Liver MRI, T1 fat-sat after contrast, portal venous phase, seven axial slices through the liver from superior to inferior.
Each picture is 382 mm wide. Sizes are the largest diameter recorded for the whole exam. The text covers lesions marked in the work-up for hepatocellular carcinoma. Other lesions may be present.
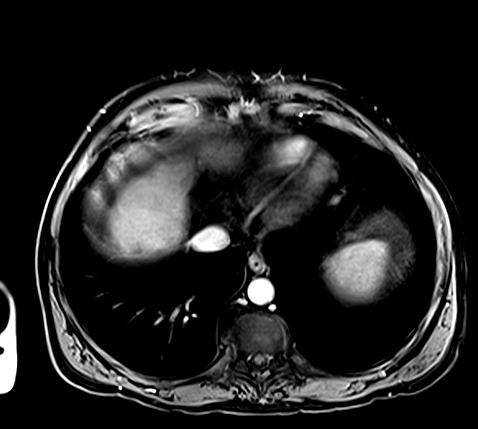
(1/7)
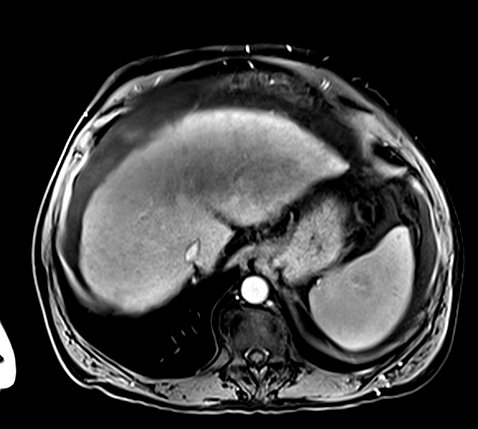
(2/7) A 15 mm lesion in segment VII has nearly the same signal as the liver in the portal venous phase.
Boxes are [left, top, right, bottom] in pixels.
Position of the lesion: [132, 243, 145, 254].
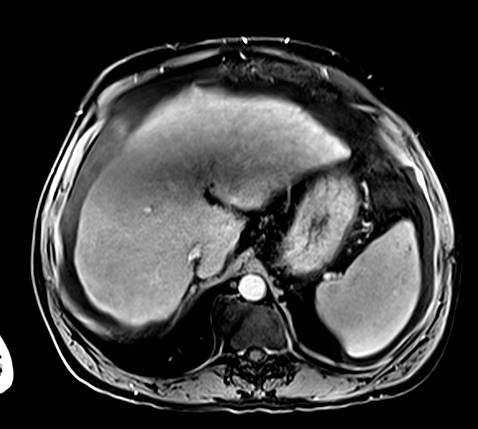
(3/7)
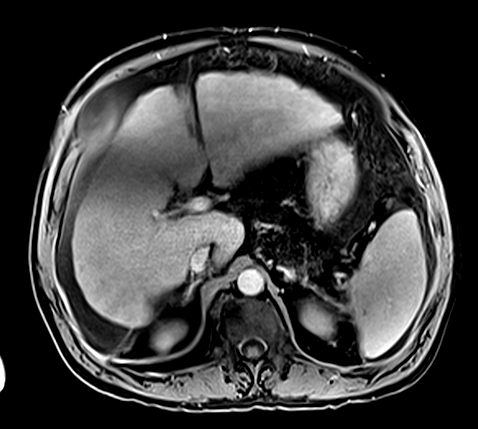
(4/7)
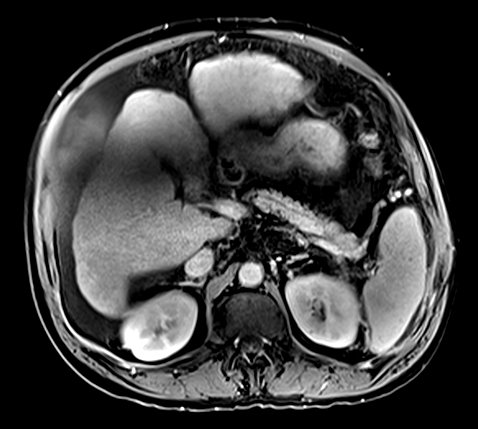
(5/7)
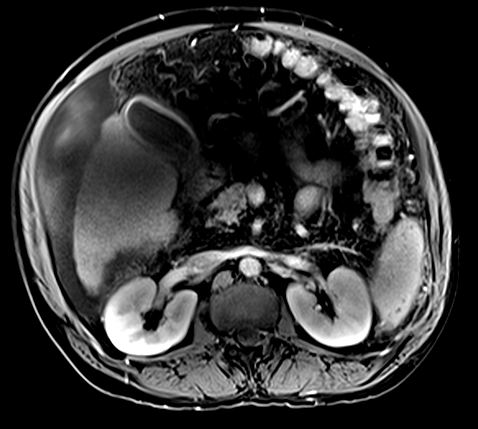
(6/7)
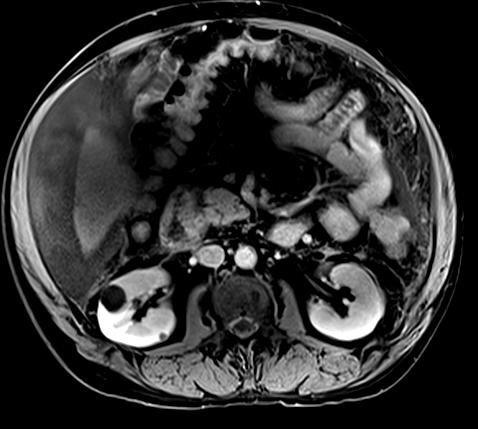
(7/7)
{"impression": "Marked on the whole exam (one): lesion of 15 mm in segment VII, LR-5, biopsy-proven HCC. Recorded pattern: single tumor; Barcelona criteria: very early stage. Known cirrhosis. Background liver as recorded for the exam: moderate cirrhotic distortion."}